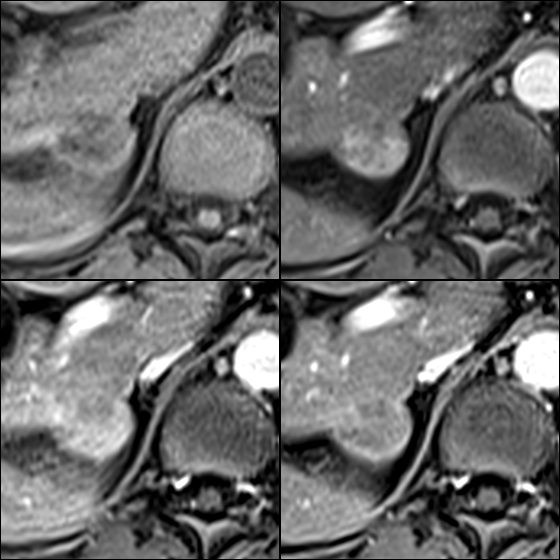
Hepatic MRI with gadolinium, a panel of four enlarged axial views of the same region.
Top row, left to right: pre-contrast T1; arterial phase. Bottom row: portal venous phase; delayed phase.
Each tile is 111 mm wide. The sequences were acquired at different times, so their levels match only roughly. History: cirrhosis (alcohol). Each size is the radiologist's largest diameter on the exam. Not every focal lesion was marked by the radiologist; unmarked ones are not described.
This image shows a 3.5 cm observation in segment VII. It is hypointense on pre-contrast T1. It is hyperenhancing in the arterial phase. It is brighter than the liver in the portal venous phase. It is about isointense to the liver in the delayed phase and is bordered by an enhancing capsule. Washout was recorded for this lesion and is subtle at most on these views. It is cut away from its widest part on these views.
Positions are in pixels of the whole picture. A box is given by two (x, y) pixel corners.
Position of the observation on the pre-contrast T1 tile: (60, 114)-(126, 184). Further features on the exam: fat in the lesion. LR-5 (definitely HCC). Biopsy showed well differentiated hepatocellular carcinoma.